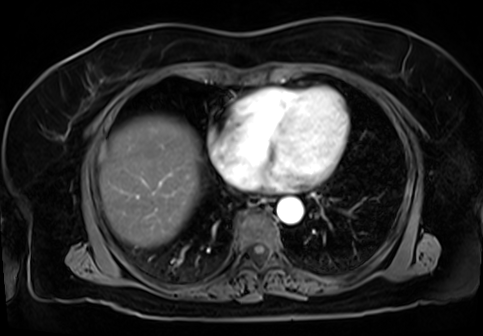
Hepatic MRI, axial image.
T1 fat-sat after contrast, arterial phase.
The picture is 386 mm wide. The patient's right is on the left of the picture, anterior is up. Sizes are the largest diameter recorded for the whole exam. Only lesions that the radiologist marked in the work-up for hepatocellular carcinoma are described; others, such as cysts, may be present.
Conclusion: No hepatocellular carcinoma was diagnosed in this patient. No cirrhosis was recorded.
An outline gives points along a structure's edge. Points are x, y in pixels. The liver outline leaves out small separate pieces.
Liver outline: (134, 119) (168, 119) (187, 126) (197, 141) (199, 155) (203, 161) (203, 167) (201, 170) (203, 188) (181, 226) (177, 232) (167, 240) (147, 245) (137, 245) (130, 242) (121, 236) (114, 228) (108, 214) (100, 182) (100, 160) (105, 142).